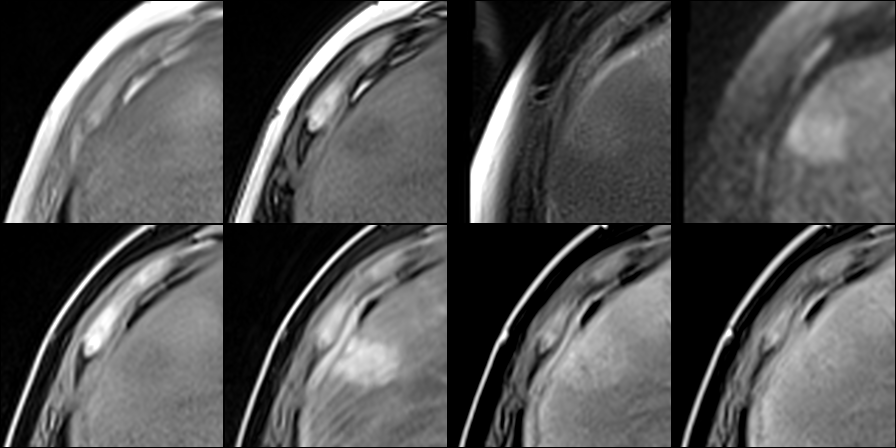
MRI of the liver with gadolinium, eight enlarged views of one part of the liver in one picture.
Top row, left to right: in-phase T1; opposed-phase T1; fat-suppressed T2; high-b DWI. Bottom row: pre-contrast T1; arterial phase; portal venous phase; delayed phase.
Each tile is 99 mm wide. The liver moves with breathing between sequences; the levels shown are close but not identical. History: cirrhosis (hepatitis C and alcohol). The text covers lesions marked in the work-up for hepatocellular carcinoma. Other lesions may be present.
{"findings": "This image shows a 35 mm segment VIII lesion. It is mildly hyperintense on T2. It is brighter than the liver on high b-value diffusion. It is about isointense to the liver on pre-contrast T1. It shows arterial phase hyperenhancement. It is brighter than the liver in the portal venous phase and has no enhancing capsule. It is brighter than the liver in the delayed phase. The radiologist also recorded washout, which is hard to see on these views.",
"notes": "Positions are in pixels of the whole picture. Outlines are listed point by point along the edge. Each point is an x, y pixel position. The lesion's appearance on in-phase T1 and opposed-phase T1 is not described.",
"position": "Outline of the lesion on the arterial phase tile: 360,337 398,346 400,368 384,386 364,386 350,381 345,376 330,375 345,346 351,340.", "impression": "35 mm segment VIII lesion. Further features on the exam: fat in the lesion. LR-5, definitely HCC. Tissue diagnosis: well differentiated HCC."}